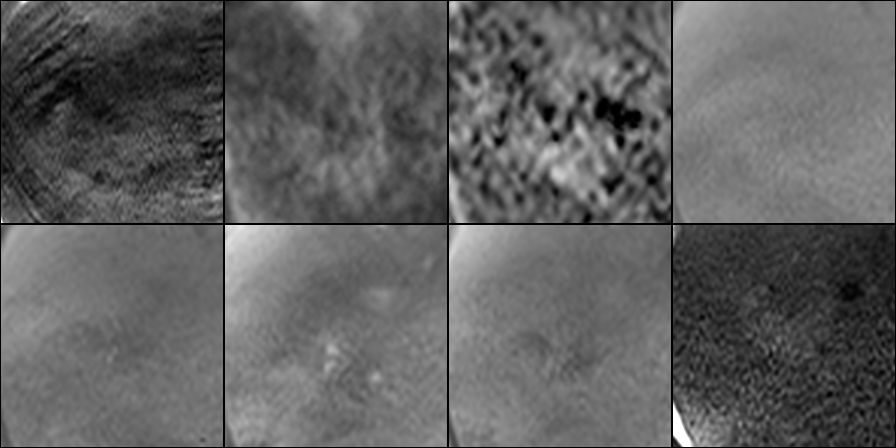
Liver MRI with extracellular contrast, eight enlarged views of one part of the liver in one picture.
Top row, left to right: fat-suppressed T2; high-b DWI; ADC map; pre-contrast T1. Bottom row: arterial phase; portal venous phase; delayed phase; T2 HASTE.
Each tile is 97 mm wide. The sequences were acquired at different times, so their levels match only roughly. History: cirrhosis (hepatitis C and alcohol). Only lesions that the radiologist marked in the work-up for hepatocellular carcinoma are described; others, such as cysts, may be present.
This patient had no HCC.